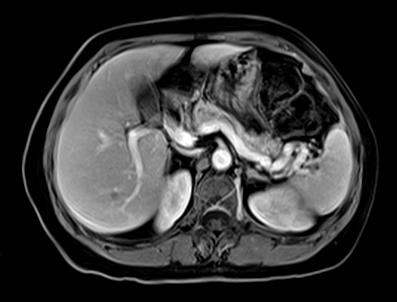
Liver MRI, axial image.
Portal venous phase T1 with fat suppression.
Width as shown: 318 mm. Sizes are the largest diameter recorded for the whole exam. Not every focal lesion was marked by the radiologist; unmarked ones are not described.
Description: Lesion of 14 mm in segment 6. It shows washout in the portal venous phase. It is cut away from its widest part here.
Conclusion: Reading of the full exam: LI-RADS LR-M. Biopsy showed moderately differentiated hepatocellular carcinoma.